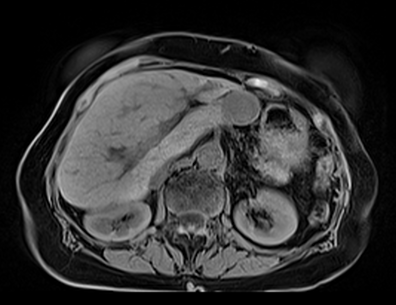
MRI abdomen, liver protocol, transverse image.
Fat-suppressed T1 before contrast.
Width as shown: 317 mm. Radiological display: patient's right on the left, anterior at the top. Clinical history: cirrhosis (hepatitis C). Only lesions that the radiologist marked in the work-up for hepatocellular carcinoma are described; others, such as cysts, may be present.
3.2 cm mass in the liver. It has low signal on pre-contrast T1.
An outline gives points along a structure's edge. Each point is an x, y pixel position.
Outline of the mass: 240,92 247,92 255,96 257,105 259,107 259,111 256,117 247,123 233,122 225,116 222,108 224,99 228,95. With all sequences, the radiologist's category is LI-RADS category LR-5 (definitely HCC). Biopsy: moderately differentiated hepatocellular carcinoma.